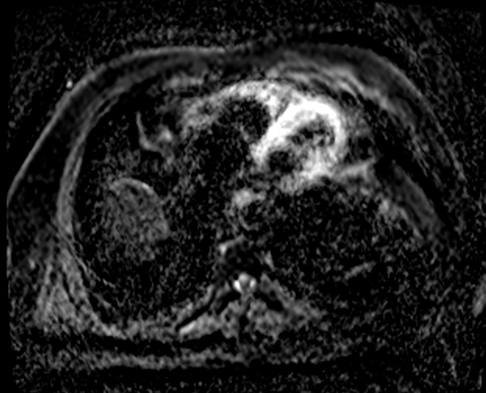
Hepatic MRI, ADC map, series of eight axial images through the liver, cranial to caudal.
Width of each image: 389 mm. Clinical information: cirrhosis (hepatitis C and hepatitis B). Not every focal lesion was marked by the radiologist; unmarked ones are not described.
1.
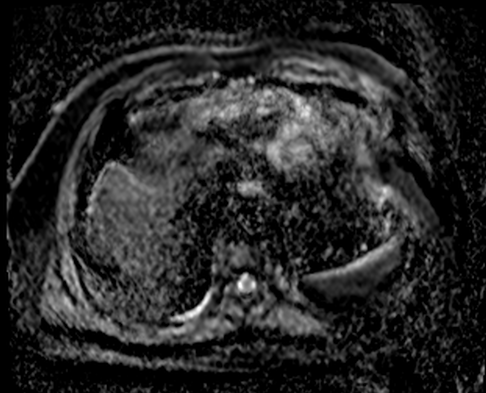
2.
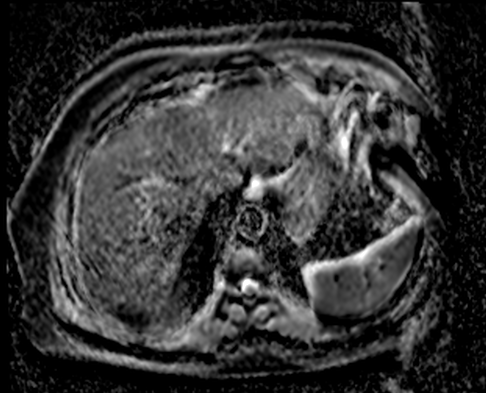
3.
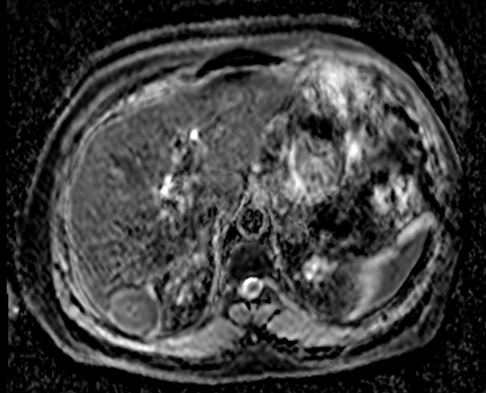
4. A 50 mm mass in segments 6 and 7 is visible on the ADC map.
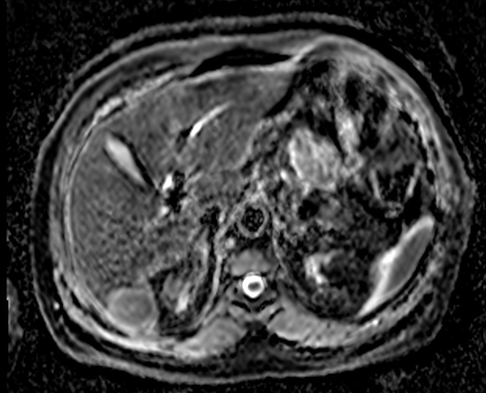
5. The mass in segments 6 and 7 is seen again. A nodule of 14 mm in segment 1 is dark on the ADC map.
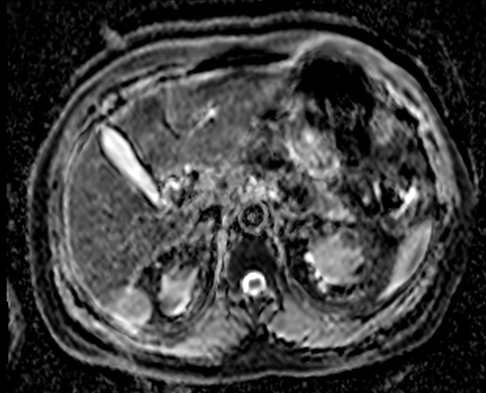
6. The mass in segments 6 and 7 is seen again.
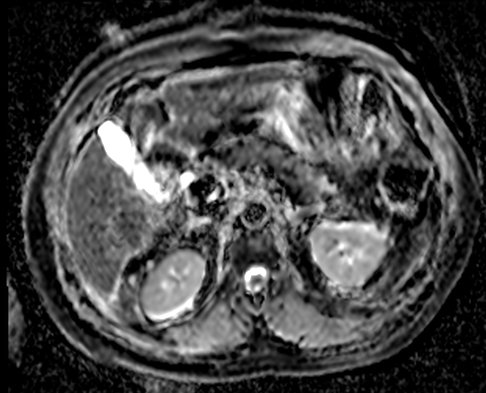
7.
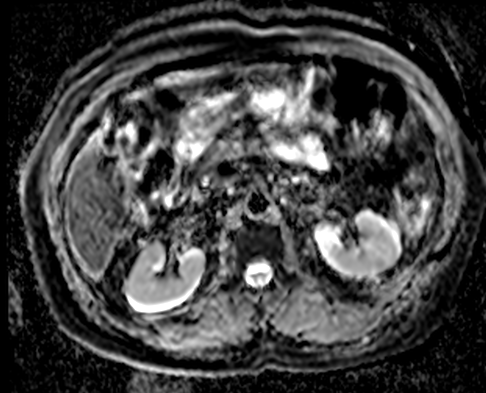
8.
Summary: Two lesions marked on this exam: nodule of 14 mm in segment 1, LR-5, HCC by imaging; 50 mm mass in segments 6 and 7, LR-5, HCC by imaging. Single tumor with satellite nodules, beyond early stage by the Barcelona criteria. The radiologist recorded mild cirrhotic distortion.